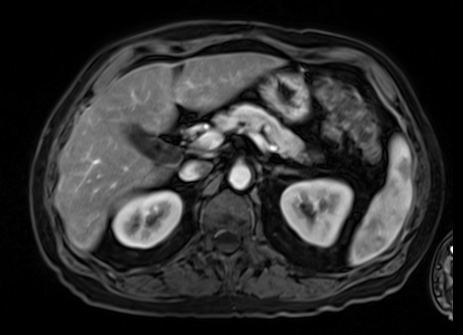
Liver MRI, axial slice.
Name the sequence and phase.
Fat-suppressed T1, arterial phase.
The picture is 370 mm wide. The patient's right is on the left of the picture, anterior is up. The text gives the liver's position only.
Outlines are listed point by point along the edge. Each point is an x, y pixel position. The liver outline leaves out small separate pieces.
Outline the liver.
The liver's border passes through 219,51 260,51 270,53 280,63 262,70 242,87 224,96 217,103 208,108 174,102 170,108 170,115 164,131 157,131 140,121 131,121 130,131 132,133 132,139 141,155 147,161 179,160 182,161 182,164 174,175 173,180 166,185 149,187 142,191 131,191 119,196 113,203 105,218 102,233 95,249 92,252 79,251 75,248 75,245 57,211 57,188 60,181 60,158 64,148 66,134 70,126 77,119 80,113 97,100 109,84 134,65 141,63 175,62.